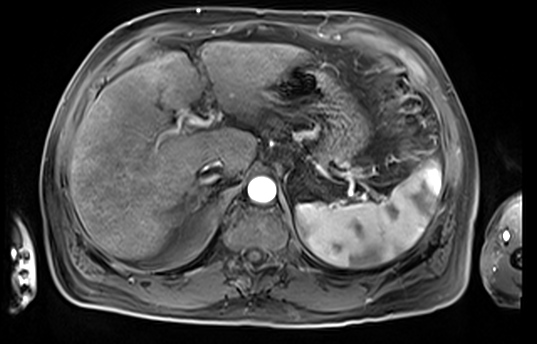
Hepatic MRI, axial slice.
Arterial phase T1 with fat suppression.
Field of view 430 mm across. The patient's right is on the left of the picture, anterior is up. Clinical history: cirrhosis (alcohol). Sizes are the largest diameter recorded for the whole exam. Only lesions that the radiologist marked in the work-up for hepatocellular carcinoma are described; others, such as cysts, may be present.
Findings: A 34 mm segment 5 lesion is seen. It is about isointense to the liver in the arterial phase. Arterial phase hyperenhancement was recorded for this lesion but is not obvious on this image.
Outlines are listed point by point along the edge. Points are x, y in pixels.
The outline of the lesion runs through 136,148 152,148 163,156 163,168 160,177 153,180 141,180 127,173 127,155.